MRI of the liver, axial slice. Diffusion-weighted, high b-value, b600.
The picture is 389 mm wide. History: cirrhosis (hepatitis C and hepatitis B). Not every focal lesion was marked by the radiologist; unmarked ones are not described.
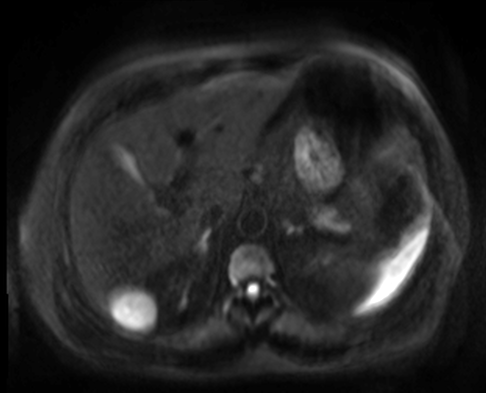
Findings: 50 mm lesion in segments VI and VII. It is markedly hyperintense on high b-value diffusion.
Conclusion: With all sequences, the radiologist's category is LR-5, definitely HCC. Diagnosed as hepatocellular carcinoma on imaging.